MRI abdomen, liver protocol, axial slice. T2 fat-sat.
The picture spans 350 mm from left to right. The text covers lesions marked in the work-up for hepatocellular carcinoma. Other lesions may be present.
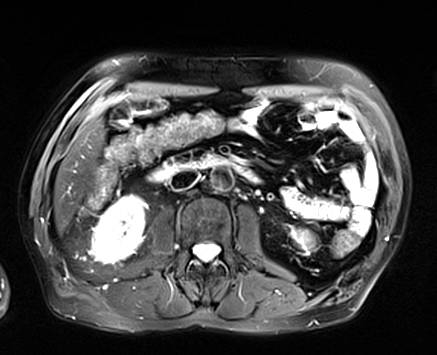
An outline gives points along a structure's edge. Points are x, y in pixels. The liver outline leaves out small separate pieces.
The outline of the liver runs through 100,115 105,117 102,136 102,154 99,158 100,166 93,174 88,190 76,208 64,221 62,233 59,233 54,222 54,197 57,179 69,153 77,144 84,132.